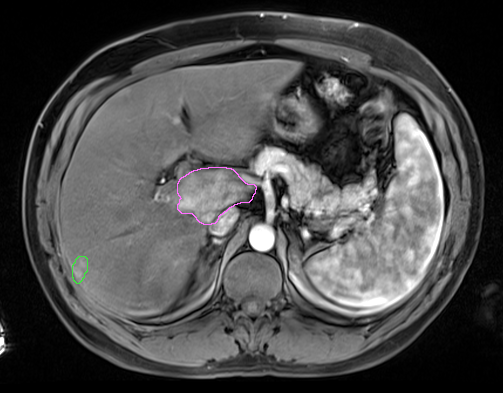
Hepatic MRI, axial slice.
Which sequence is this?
Arterial phase T1 with fat suppression.
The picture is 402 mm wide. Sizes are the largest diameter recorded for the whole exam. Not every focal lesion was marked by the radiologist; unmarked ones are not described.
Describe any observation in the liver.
This image shows a 1.9 cm observation in segment 7. It enhances more than the liver in the arterial phase. A 7.0 cm observation in segment 1 is seen. It is hyperenhancing in the arterial phase.
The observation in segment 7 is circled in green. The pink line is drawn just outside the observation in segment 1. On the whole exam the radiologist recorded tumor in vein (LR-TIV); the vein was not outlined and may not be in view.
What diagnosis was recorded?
Whole exam. The observation in segment 7: LR-5, biopsy-proven HCC. The observation in segment 1: recorded as HCC.